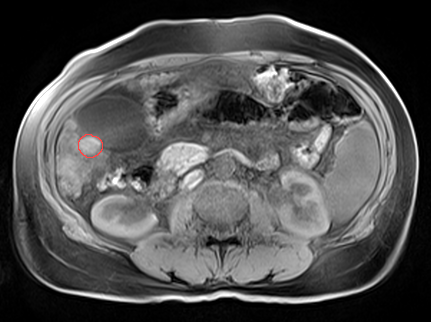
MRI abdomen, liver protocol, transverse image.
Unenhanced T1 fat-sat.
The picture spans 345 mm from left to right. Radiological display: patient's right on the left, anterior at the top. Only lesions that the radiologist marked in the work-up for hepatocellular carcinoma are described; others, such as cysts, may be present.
- Findings: An observation of 18 mm in segment VI is seen. It can be seen on pre-contrast T1.
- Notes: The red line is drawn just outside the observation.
- Impression: Reading of the full exam: LI-RADS category LR-5 (definitely HCC). Diagnosed as hepatocellular carcinoma on imaging.